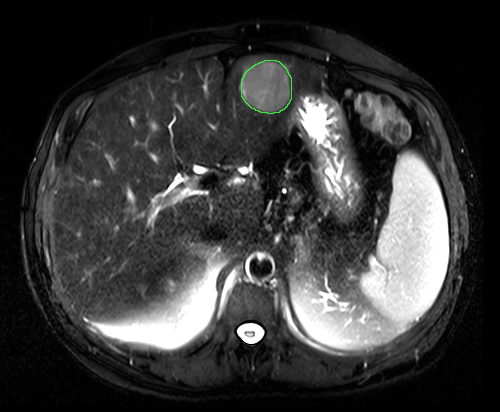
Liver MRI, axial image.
Fat-suppressed T2.
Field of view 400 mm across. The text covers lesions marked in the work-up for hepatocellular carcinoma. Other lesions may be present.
42 mm mass in segment III. It is hyperintense on T2.
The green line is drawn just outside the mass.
On the whole exam it was read as LR-5, definitely HCC. Diagnosed as hepatocellular carcinoma on imaging.